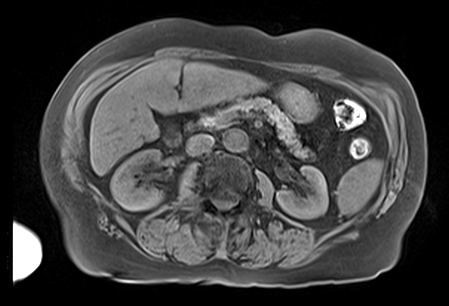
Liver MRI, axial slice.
Pre-contrast T1 with fat suppression.
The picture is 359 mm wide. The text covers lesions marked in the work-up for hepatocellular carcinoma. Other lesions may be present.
FINDINGS: This image shows a 14 mm lesion in segment IV. It is mildly hyperintense on pre-contrast T1.
Impression: Reading of the full exam: LR-5 (definitely HCC). Biopsy showed well differentiated hepatocellular carcinoma.